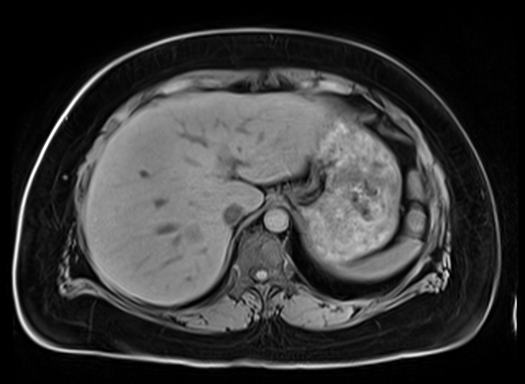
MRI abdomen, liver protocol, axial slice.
Unenhanced T1 fat-sat.
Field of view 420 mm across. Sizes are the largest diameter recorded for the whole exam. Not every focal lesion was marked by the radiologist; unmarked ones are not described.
{"findings": "Nodule of 2.1 cm in segment 7. It has low signal on pre-contrast T1.", "impression": "On the whole exam it was read as LI-RADS LR-5. Biopsy: well differentiated hepatocellular carcinoma."}